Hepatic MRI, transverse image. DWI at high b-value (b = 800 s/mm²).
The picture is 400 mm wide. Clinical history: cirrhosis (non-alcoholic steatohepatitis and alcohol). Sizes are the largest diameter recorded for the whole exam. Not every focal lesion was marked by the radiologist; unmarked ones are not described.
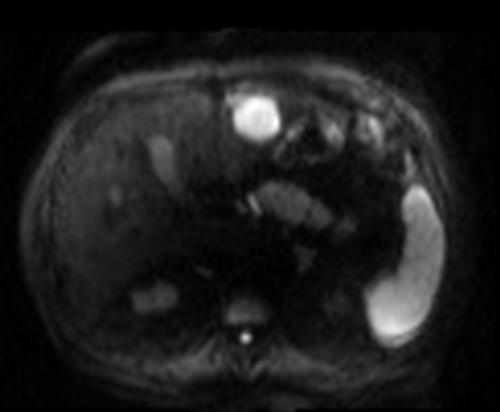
This image shows a mass of 4.2 cm in segment 3. It is much brighter than the liver on high b-value diffusion.
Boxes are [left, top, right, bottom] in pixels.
Position of the mass: [234, 97, 278, 141]. Reading of the full exam: LR-5, definitely HCC. Diagnosed as hepatocellular carcinoma on imaging.